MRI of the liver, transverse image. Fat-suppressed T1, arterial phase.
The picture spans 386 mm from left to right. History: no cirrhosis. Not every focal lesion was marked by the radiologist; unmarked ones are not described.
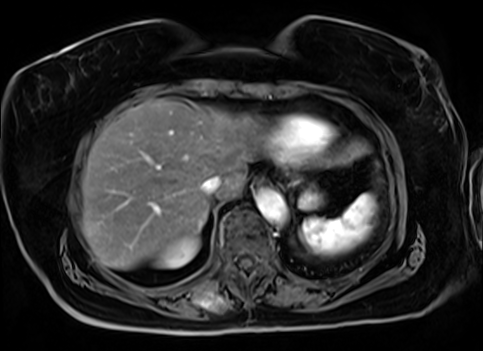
No HCC was found on this exam.